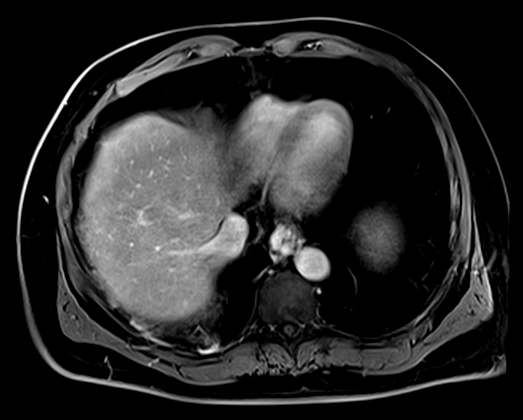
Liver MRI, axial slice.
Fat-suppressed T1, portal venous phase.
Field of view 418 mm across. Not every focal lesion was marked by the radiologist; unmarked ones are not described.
FINDINGS: A nodule of 26 mm in segment VIII is seen. It does not wash out in the portal venous phase and shows no capsule.
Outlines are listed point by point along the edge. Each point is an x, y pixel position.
The outline of the nodule runs through 146,228 162,229 166,233 166,239 160,244 143,244 141,242 141,238 144,235.
Impression: With all sequences, the radiologist's category is LI-RADS category LR-3 (intermediate probability of malignancy). The radiologist's working diagnosis was a dysplastic nodule.